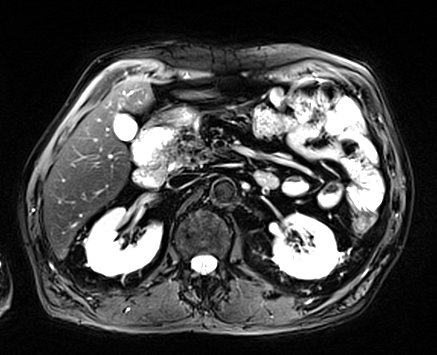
MRI abdomen, liver protocol, transverse image.
Fat-suppressed T2.
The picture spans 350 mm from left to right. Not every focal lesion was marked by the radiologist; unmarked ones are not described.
This patient had no HCC. No cirrhosis was recorded.
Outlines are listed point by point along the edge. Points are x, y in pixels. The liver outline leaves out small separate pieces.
The liver's border passes through 124,83 147,85 150,92 150,100 139,108 138,111 134,112 125,106 120,106 111,117 112,132 115,138 126,149 126,175 120,187 88,214 73,235 65,255 61,256 54,248 46,229 46,184 49,176 54,170 54,167 63,155 66,146 71,139 75,137 84,122 96,111 104,100 106,100. A separate part of the liver in this plane: 178,92 193,92 195,94 204,95 196,97 182,97.